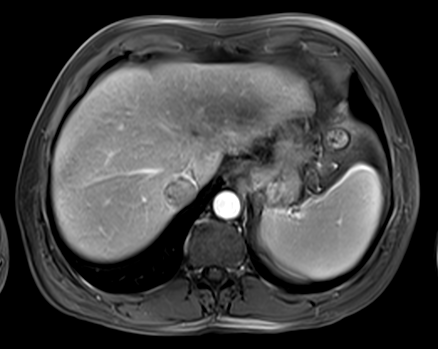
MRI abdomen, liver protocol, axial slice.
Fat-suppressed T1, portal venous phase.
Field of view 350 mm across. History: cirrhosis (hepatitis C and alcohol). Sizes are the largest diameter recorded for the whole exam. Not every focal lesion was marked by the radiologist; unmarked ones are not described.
FINDINGS: 32 mm segment 7 lesion. It shows washout in the portal venous phase. The radiologist also recorded an enhancing capsule in the portal venous phase.
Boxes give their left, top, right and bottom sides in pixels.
The lesion lies within left=164, top=175, right=197, bottom=209.
Summary: With all sequences, the radiologist's category is LI-RADS category LR-5 (definitely HCC). Biopsy showed moderately differentiated hepatocellular carcinoma.